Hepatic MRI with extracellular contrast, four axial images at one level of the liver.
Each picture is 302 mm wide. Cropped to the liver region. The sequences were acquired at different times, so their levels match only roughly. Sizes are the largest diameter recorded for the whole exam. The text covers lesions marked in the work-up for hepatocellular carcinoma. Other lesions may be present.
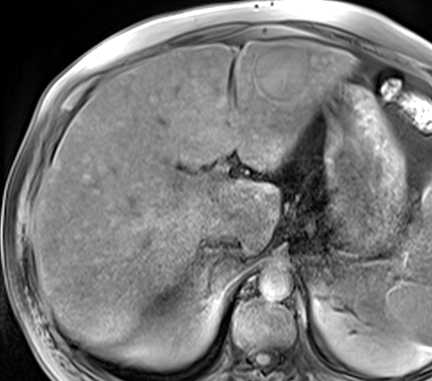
1. Unenhanced T1 fat-sat. A mass of 42 mm in segment 3 has nearly the same signal as the liver on pre-contrast T1.
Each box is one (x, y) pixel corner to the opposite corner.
Position of the mass: (256, 48) to (309, 98).
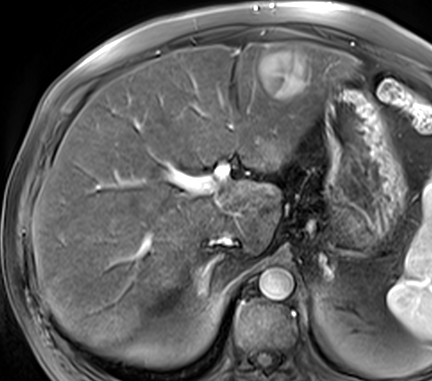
2. T1 fat-sat after contrast, arterial phase. The mass enhances more than the liver in the arterial phase. Position of the mass: (259, 52) to (305, 98).
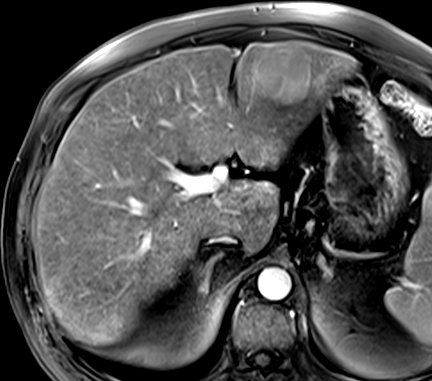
3. Portal venous phase T1 with fat suppression. The mass is brighter than the liver in the portal venous phase. Bounding box of the mass: (258, 54) to (309, 101).
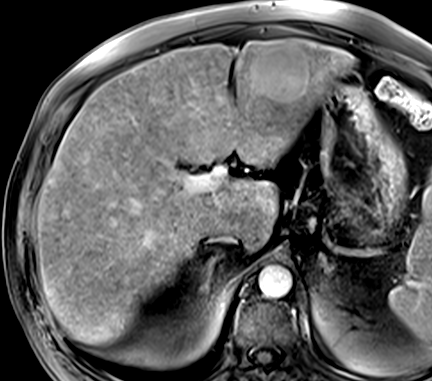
4. T1 fat-sat after contrast, delayed phase. The mass is brighter than the liver in the delayed phase. Position of the mass: (256, 48) to (307, 98).
- Findings: An enhancing capsule was recorded for this lesion. Washout was recorded for this lesion but is not obvious on these images.
- Impression: 42 mm segment 3 mass. Major LI-RADS features recorded: arterial phase hyperenhancement, washout and an enhancing capsule. LI-RADS category LR-5 (definitely HCC). Diagnosed as hepatocellular carcinoma on imaging.